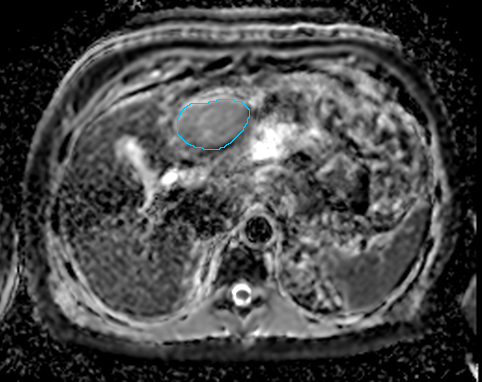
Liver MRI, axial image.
Apparent diffusion coefficient map.
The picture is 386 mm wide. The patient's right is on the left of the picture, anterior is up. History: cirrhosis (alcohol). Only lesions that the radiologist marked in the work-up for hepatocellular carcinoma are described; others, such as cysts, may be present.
FINDINGS: This image shows a 62 mm lesion in segments II and III. It is visible on the ADC map.
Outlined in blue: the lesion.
Impression: On the whole exam it was read as LR-5, definitely HCC. HCC by imaging criteria.